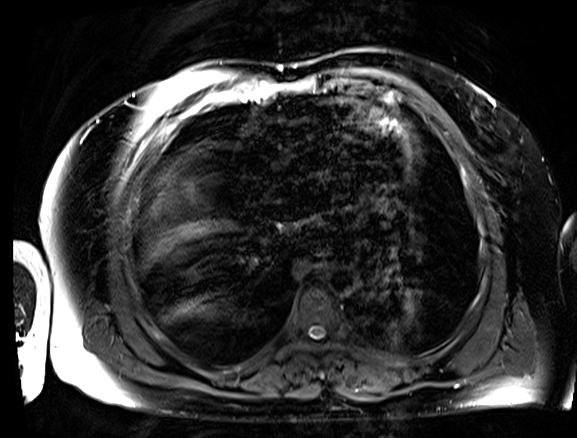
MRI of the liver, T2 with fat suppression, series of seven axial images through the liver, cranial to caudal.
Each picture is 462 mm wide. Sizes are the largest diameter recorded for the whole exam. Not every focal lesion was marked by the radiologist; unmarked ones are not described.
Image 1
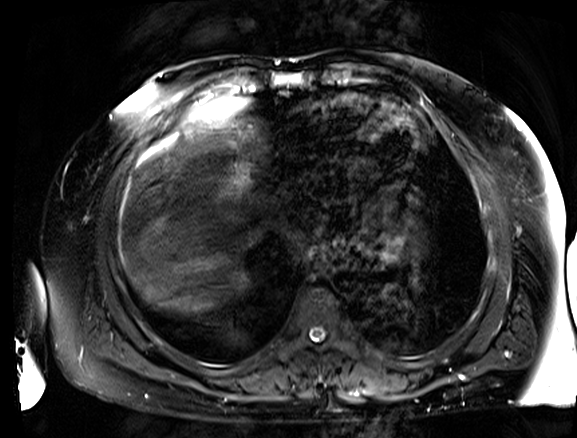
Image 2
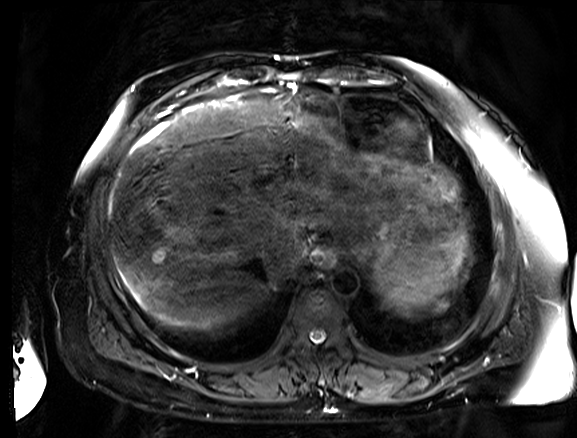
Image 3
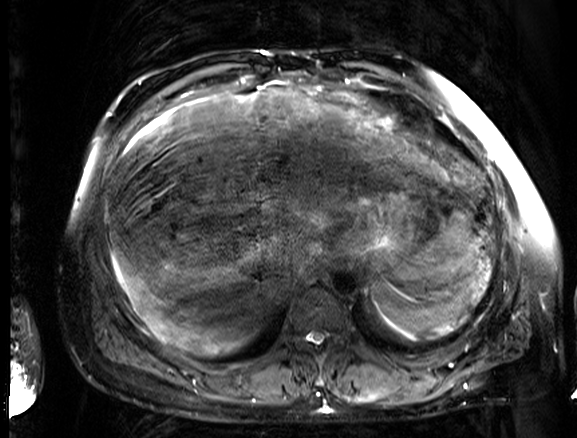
Image 4
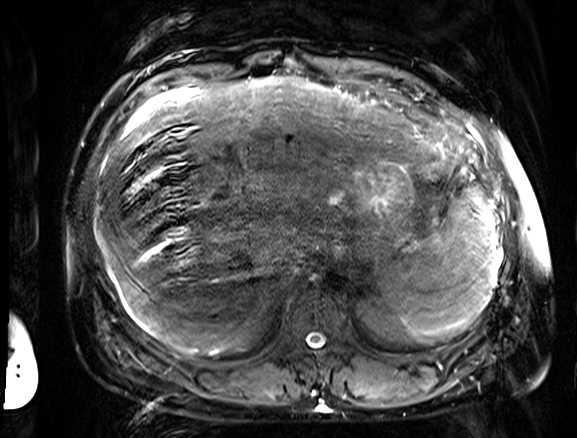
Image 5
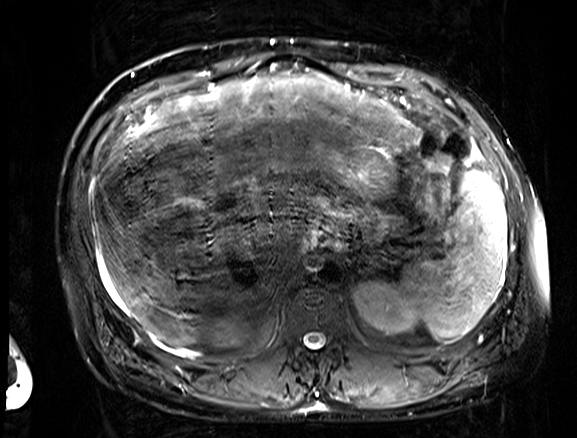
Image 6
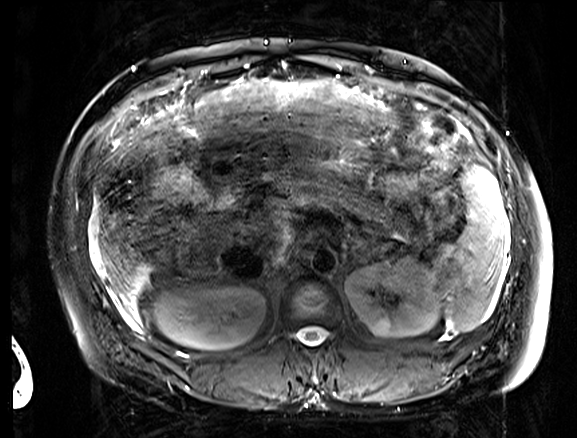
Image 7
Impression: No hepatocellular carcinoma was diagnosed in this patient. Known cirrhosis.